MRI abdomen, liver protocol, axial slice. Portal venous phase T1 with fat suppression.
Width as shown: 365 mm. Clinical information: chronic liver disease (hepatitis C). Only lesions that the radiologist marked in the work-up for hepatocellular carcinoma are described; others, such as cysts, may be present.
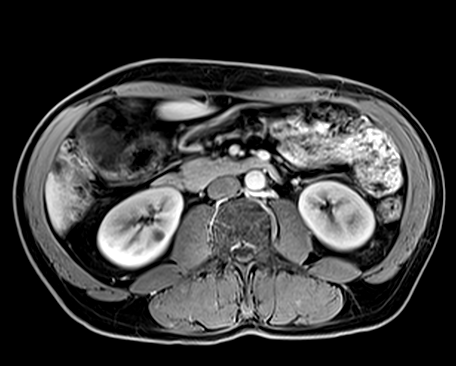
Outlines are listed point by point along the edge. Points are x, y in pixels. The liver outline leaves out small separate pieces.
Liver outline: 176,102 197,102 200,105 210,108 212,111 198,114 196,116 187,116 182,119 172,119 161,111 161,108 164,105 174,104. Another part of it: 50,175 50,179 59,200 59,215 62,223 58,227 54,224 47,202 47,184.